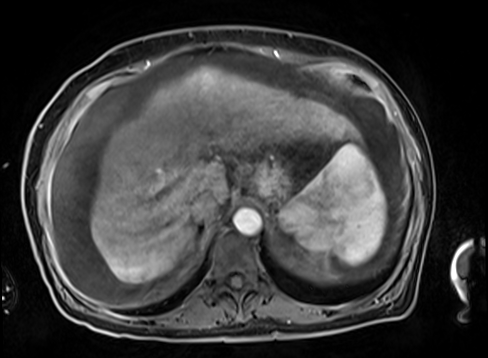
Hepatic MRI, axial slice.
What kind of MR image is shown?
Fat-suppressed T1, arterial phase.
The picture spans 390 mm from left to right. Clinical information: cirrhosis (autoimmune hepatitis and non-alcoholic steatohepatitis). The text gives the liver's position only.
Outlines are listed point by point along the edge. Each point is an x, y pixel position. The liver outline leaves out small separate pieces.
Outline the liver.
The liver's border passes through 200,68 246,70 291,92 304,95 307,98 317,101 323,107 332,110 353,125 356,129 355,138 353,141 344,140 341,142 275,139 256,143 246,151 226,154 225,158 228,164 226,205 218,219 205,232 199,241 187,264 175,275 157,286 131,285 124,282 109,269 106,259 94,245 92,240 91,217 97,195 97,165 106,144 116,135 121,127 136,118 163,86 172,85 178,82 185,74.